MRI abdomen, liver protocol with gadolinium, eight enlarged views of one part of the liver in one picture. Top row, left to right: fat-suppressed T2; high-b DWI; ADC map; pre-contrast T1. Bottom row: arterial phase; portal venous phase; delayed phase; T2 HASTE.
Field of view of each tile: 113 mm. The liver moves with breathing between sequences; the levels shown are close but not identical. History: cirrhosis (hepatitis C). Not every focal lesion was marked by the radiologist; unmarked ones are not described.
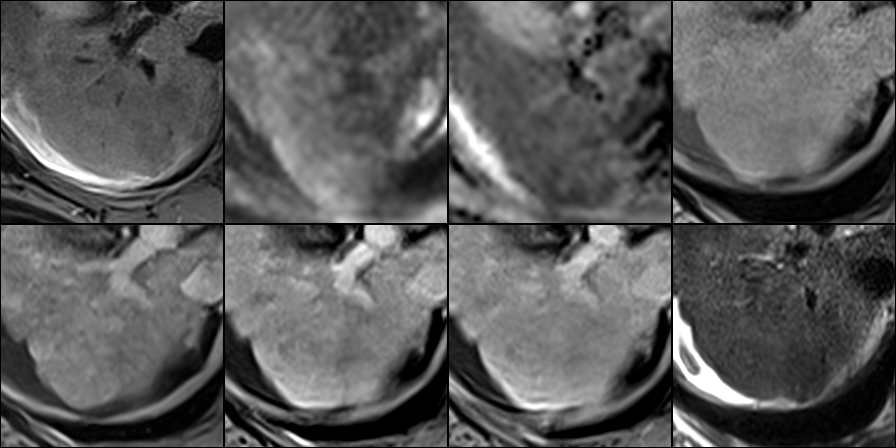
Impression: This patient had no HCC.